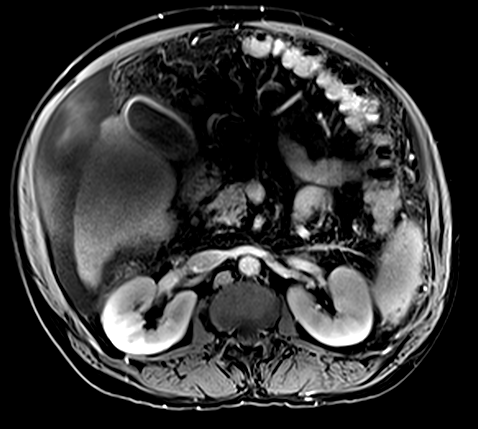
Liver MRI, axial image.
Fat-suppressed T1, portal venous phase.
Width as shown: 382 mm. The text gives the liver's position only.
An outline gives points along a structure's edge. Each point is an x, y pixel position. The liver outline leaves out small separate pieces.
The liver's border passes through 107,120 114,120 124,137 135,148 151,156 168,171 170,175 170,191 165,204 165,212 172,224 170,230 164,236 159,236 153,232 141,232 138,234 130,234 120,239 103,256 94,281 91,283 87,278 82,264 81,241 79,239 79,203 81,200 82,185 84,183 87,170 94,155 94,151 99,145 104,125.